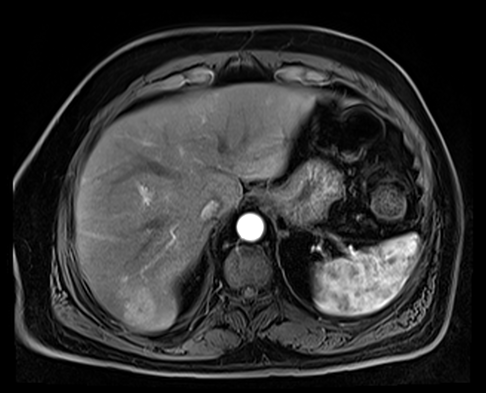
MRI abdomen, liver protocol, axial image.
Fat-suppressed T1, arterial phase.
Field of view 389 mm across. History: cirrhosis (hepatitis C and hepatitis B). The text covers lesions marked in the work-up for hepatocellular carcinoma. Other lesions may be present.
{"findings": "There is a lesion of 5.0 cm in segments 6 and 7. It shows arterial phase hyperenhancement. It is cut away from its widest part here.", "impression": "Reading of the full exam: LR-5, definitely HCC. Diagnosed as hepatocellular carcinoma on imaging."}